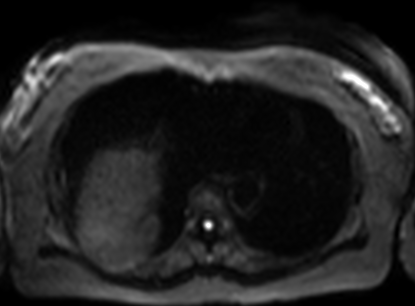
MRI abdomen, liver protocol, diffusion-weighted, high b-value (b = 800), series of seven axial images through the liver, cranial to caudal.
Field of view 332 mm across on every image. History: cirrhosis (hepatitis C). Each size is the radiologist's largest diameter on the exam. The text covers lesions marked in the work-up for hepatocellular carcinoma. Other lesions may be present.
Image 1
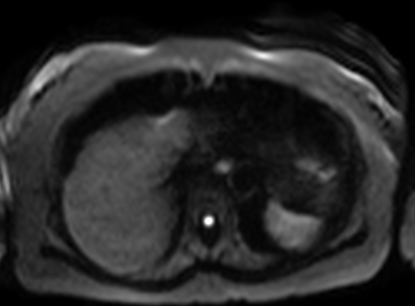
Image 2
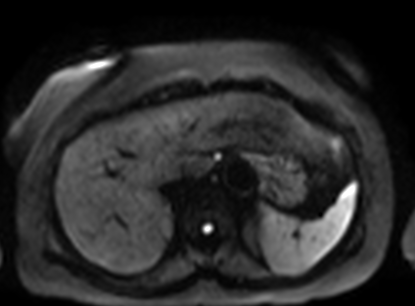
Image 3
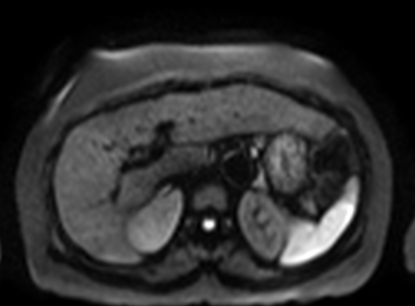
Image 4
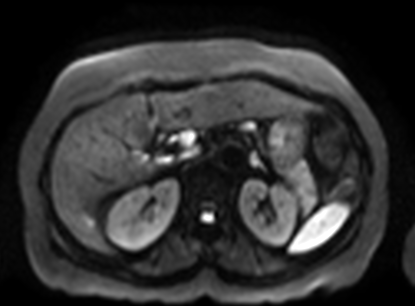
Image 5
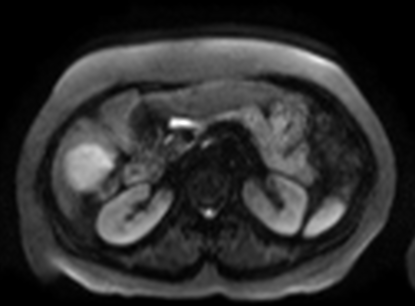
Image 6: A 4.7 cm mass in segment 5 is brighter than the liver on high b-value diffusion.
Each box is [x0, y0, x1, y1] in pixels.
The mass lies within [62, 148, 114, 193].
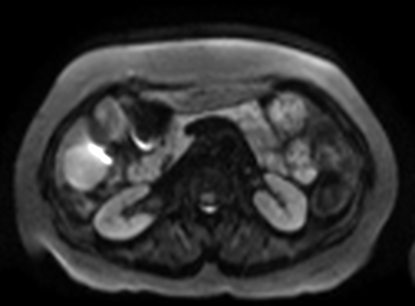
Image 7: The mass is seen again. The mass lies within [66, 144, 111, 189].
Impression: One lesion marked on this exam: 4.7 cm mass in segment 5, LR-5, biopsy-proven HCC. Single tumor, early stage by the Barcelona criteria. Background liver as recorded for the exam: mild cirrhotic distortion.